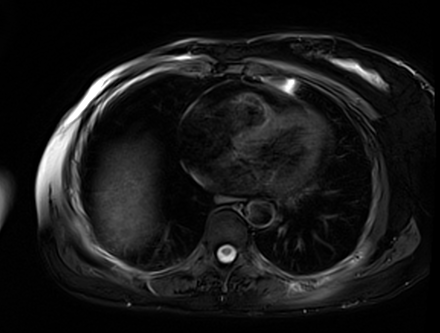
MRI abdomen, liver protocol, axial image.
T2 with fat suppression.
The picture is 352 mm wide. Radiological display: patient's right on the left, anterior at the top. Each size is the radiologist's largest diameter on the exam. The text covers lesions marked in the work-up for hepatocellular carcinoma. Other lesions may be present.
- Findings: Nodule of 14 mm in segment 7. It is mildly hyperintense on T2. It is cut away from its widest part here.
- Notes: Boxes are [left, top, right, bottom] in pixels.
- Position: Bounding box of the nodule: [102, 191, 108, 200].